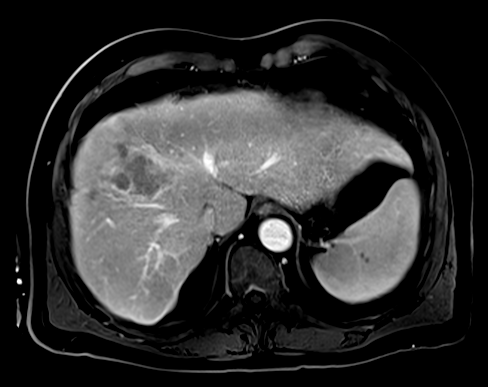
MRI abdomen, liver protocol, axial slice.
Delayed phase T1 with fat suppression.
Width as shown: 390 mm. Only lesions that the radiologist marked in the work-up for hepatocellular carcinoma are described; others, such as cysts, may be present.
70 mm segment VIII lesion. It washes out in the delayed phase and has an enhancing capsule.
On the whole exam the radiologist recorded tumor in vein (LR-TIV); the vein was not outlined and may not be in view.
Recorded as hepatocellular carcinoma.